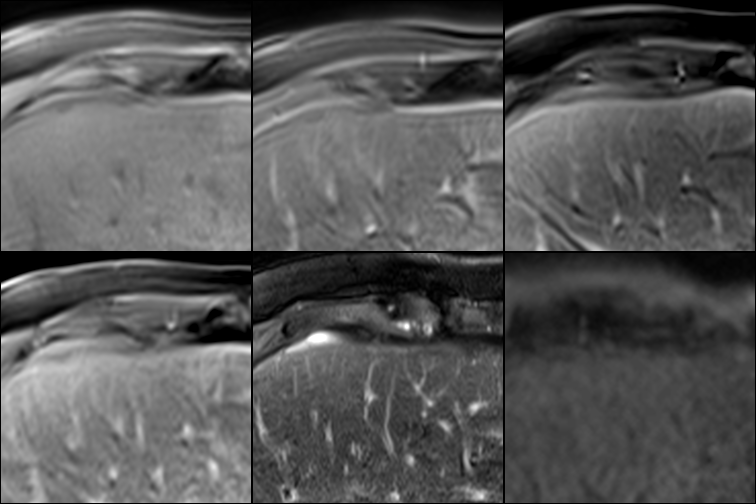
Liver MRI with gadolinium, six enlarged views of one part of the liver in one picture.
Tiles from left to right. Upper row: pre-contrast T1; arterial phase; portal venous phase. Lower row: delayed phase; fat-suppressed T2; high-b DWI.
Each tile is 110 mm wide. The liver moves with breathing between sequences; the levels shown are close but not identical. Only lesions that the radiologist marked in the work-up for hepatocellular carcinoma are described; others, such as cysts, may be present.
Conclusion: No hepatocellular carcinoma was diagnosed in this patient. Known cirrhosis.